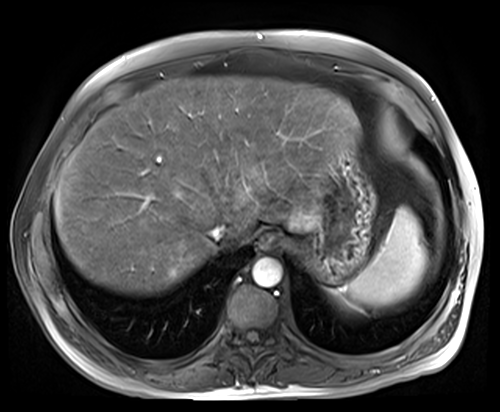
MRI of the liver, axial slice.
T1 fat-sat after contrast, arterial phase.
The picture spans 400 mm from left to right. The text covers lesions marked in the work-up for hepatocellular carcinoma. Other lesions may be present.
FINDINGS: A 28 mm segment 2 lesion is seen. It enhances more than the liver in the arterial phase. It is cut away from its widest part here.
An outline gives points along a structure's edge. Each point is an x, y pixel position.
Outline of the lesion: (292, 216) (312, 216) (314, 221) (311, 227) (306, 231) (292, 231) (287, 228) (287, 221).